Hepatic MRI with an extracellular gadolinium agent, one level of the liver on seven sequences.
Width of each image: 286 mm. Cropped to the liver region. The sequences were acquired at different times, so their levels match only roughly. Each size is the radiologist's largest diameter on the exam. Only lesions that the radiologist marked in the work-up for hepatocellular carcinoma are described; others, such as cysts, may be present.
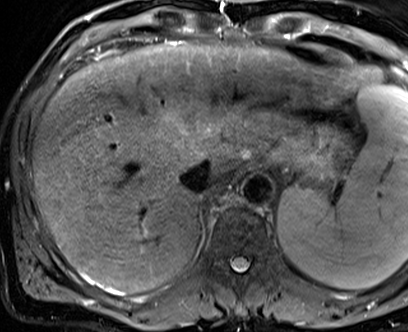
(1/7) T2 with fat suppression. The 13 mm segment 7 lesion is not visible on T2.
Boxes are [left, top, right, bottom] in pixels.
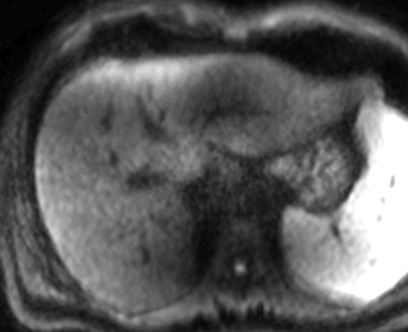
(2/7) DWI at high b-value (b = 600 s/mm²). The lesion cannot be told from the liver on high b-value diffusion.
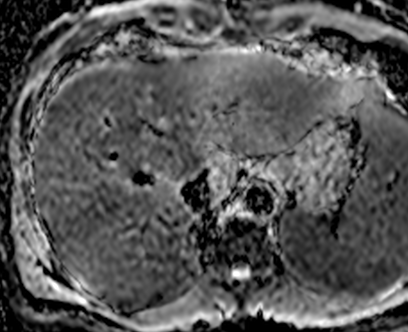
(3/7) ADC map. The lesion cannot be told from the liver on the ADC map.
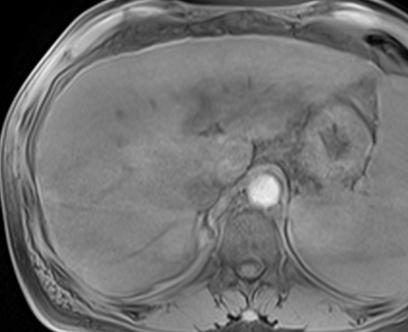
(4/7) Pre-contrast T1 with fat suppression. The lesion is not visible on pre-contrast T1.
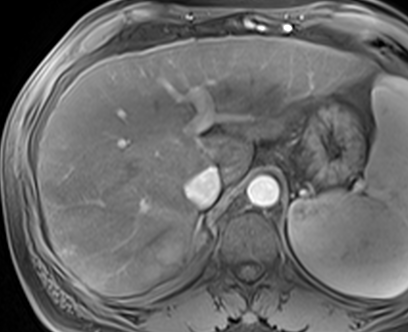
(5/7) T1 fat-sat after contrast, arterial phase. The lesion shows arterial phase hyperenhancement. Position of the lesion: [60, 243, 76, 255].
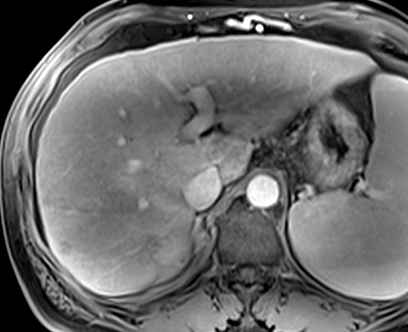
(6/7) T1 fat-sat after contrast, portal venous phase. The lesion has nearly the same signal as the liver in the portal venous phase and has an enhancing capsule. The lesion lies within [59, 241, 73, 255].
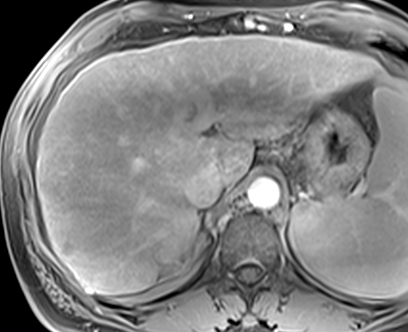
(7/7) Delayed phase T1 with fat suppression. The lesion is darker than the liver in the delayed phase (washout) and is bordered by an enhancing capsule. Position of the lesion: [60, 243, 74, 256].
FINDINGS: There is no restricted diffusion.
Summary: 13 mm segment 7 lesion. Major features: arterial phase hyperenhancement, washout and an enhancing capsule. LI-RADS LR-5. Diagnosed as hepatocellular carcinoma on imaging.